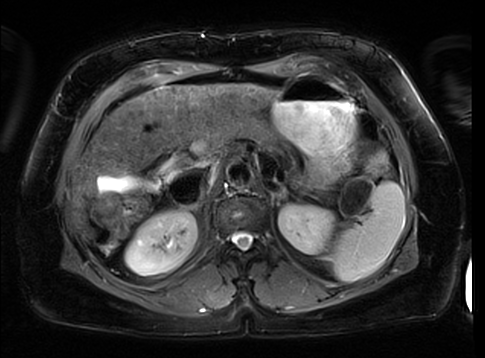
Liver MRI, transverse image.
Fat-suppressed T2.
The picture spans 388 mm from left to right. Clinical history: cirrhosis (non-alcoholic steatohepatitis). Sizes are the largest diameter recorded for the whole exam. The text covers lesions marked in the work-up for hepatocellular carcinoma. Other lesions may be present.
- Findings: This image shows a mass of 30 mm in segment V. It is about isointense to the liver on T2.
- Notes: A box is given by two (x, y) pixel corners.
- Position: Bounding box of the mass: (95, 192)-(120, 226).
- Impression: Reading of the full exam: LI-RADS category LR-5 (definitely HCC). Biopsy: well differentiated hepatocellular carcinoma.